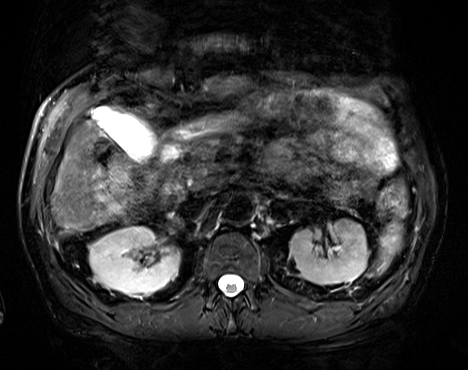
MRI abdomen, liver protocol, transverse image.
T2 with fat suppression.
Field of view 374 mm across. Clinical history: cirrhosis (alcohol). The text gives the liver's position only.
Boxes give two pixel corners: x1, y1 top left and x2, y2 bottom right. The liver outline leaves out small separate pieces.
The liver lies within x1=54 y1=122 x2=96 y2=227. Another part of it: x1=205 y1=77 x2=243 y2=92.